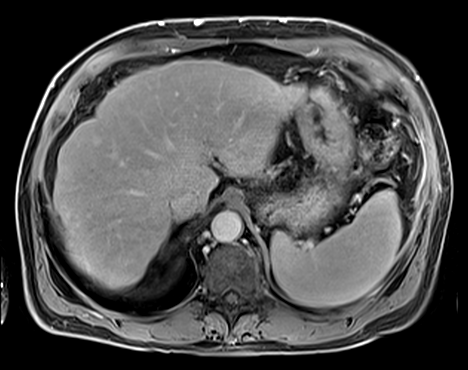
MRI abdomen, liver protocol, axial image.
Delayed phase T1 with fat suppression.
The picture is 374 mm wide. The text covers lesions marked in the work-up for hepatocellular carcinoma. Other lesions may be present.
FINDINGS: This image shows a 12 mm segment 8 nodule. It shows no washout in the delayed phase and shows no capsule. This slice passes off its center.